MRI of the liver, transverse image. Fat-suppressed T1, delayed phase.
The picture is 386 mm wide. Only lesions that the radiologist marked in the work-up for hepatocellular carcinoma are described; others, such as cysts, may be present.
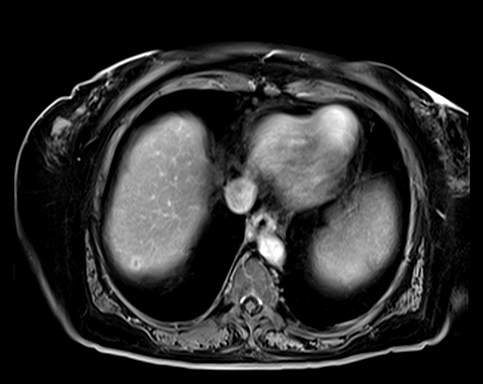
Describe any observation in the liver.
There is a 12 mm lesion in segment 7. It shows no washout in the delayed phase and has an enhancing capsule.
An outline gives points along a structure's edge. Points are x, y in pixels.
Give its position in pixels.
The outline of the lesion runs through (135, 257) (137, 257) (140, 261) (140, 266) (138, 269) (132, 266) (133, 258).